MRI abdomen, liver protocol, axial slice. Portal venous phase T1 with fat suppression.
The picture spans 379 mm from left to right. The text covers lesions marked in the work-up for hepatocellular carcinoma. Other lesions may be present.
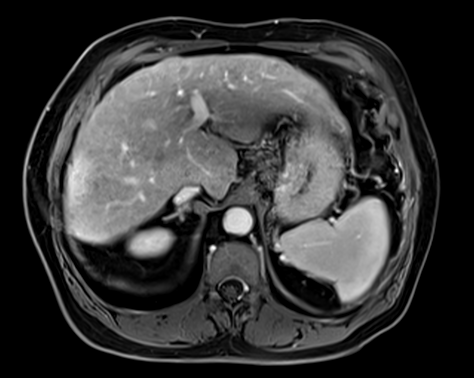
Reading: A lesion of 63 mm in segments 5, 6, 7 and 8 is seen. It remains hyperintense to the liver in the portal venous phase without washout and shows no capsule. This slice passes off its center.
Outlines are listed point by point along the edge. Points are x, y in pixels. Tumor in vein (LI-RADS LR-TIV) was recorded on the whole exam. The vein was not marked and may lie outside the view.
Outline of the lesion: (83, 157) (88, 159) (95, 168) (95, 174) (91, 179) (92, 192) (90, 196) (87, 196) (81, 204) (71, 207) (66, 203) (68, 172) (71, 166) (77, 163).
IMPRESSION: Biopsy showed hepatocellular carcinoma.